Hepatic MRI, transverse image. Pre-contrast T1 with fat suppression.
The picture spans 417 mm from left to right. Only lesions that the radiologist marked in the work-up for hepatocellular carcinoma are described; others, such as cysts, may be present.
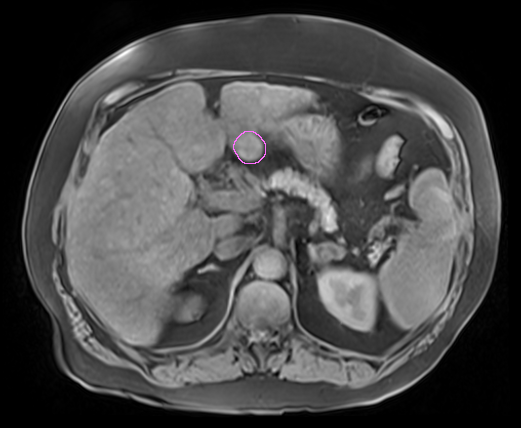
{"findings": "25 mm segment III nodule. It is hyperintense on pre-contrast T1.",
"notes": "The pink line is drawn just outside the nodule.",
"impression": "With all sequences, the radiologist's category is LI-RADS category LR-5 (definitely HCC). HCC by imaging criteria."}